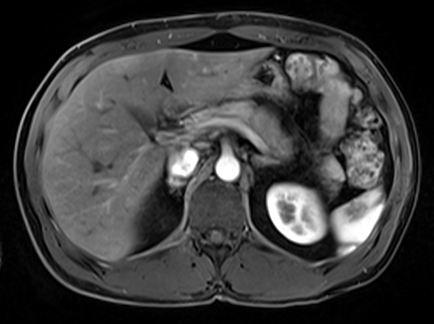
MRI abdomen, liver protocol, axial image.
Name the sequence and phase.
Arterial phase T1 with fat suppression.
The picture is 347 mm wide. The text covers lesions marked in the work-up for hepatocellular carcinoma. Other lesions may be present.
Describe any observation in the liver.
This patient had no HCC. Chronic liver disease without cirrhosis.
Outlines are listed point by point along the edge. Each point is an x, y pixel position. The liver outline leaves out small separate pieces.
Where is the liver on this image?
The liver's border passes through 266,49 271,49 246,69 237,81 224,93 217,96 176,96 171,85 169,72 165,67 161,73 159,85 170,91 173,96 165,98 159,104 158,109 153,115 147,114 134,102 123,104 147,139 159,148 161,152 161,163 155,183 135,211 132,219 128,245 121,254 107,254 98,249 91,248 77,241 64,231 55,213 47,185 45,183 46,157 48,146 54,133 54,128 59,115 84,80 106,63 122,58 159,51 185,51 192,54 207,56 229,56 244,55.